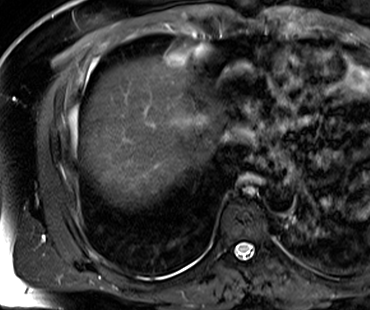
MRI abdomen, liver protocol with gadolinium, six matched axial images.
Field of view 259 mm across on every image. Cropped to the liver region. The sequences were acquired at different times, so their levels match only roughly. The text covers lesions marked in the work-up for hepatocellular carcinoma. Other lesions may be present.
1. T2 fat-sat.
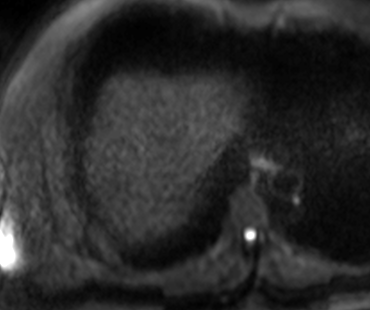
2. DWI at high b-value, b600.
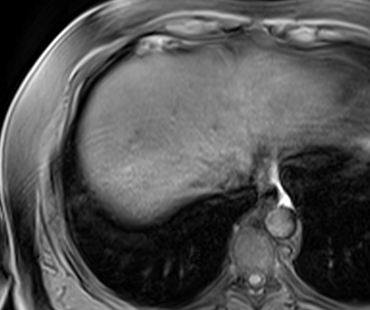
3. Fat-suppressed T1 before contrast.
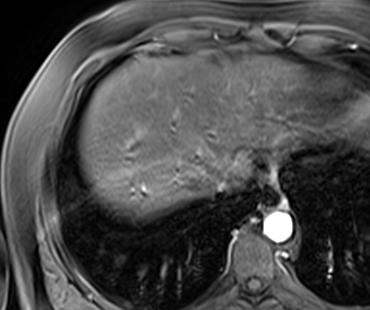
4. Fat-suppressed T1, arterial phase.
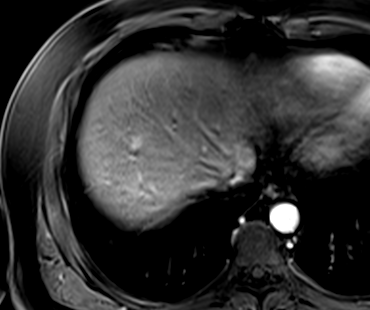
5. T1 fat-sat after contrast, portal venous phase.
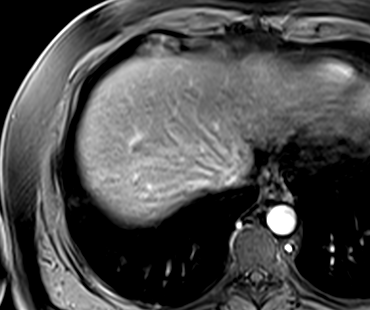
6. Delayed phase T1 with fat suppression.
No HCC was found on this exam. Known cirrhosis.